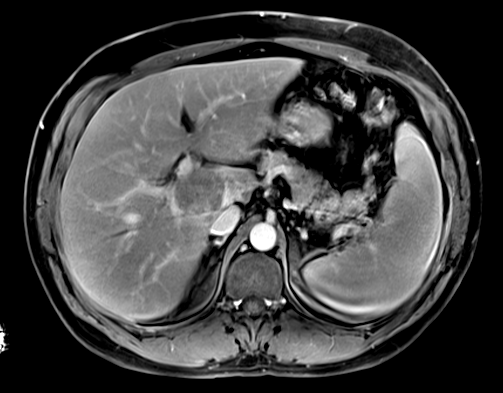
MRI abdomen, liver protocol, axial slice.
Delayed phase T1 with fat suppression.
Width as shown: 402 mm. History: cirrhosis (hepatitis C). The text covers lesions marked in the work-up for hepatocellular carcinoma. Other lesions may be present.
Reading: 7.0 cm segment 1 observation. It washes out in the delayed phase. The radiologist also recorded an enhancing capsule in the delayed phase.
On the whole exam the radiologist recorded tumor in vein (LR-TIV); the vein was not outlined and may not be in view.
Impression: Recorded as hepatocellular carcinoma.